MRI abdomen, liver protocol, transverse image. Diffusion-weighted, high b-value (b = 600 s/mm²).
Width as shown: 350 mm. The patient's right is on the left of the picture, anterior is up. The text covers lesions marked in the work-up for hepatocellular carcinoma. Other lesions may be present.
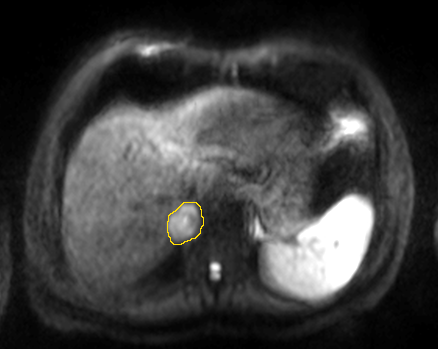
This image shows a 32 mm segment VII mass. It is brighter than the liver on high b-value diffusion.
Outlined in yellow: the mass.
With all sequences, the radiologist's category is LI-RADS LR-5. Biopsy: moderately differentiated hepatocellular carcinoma.